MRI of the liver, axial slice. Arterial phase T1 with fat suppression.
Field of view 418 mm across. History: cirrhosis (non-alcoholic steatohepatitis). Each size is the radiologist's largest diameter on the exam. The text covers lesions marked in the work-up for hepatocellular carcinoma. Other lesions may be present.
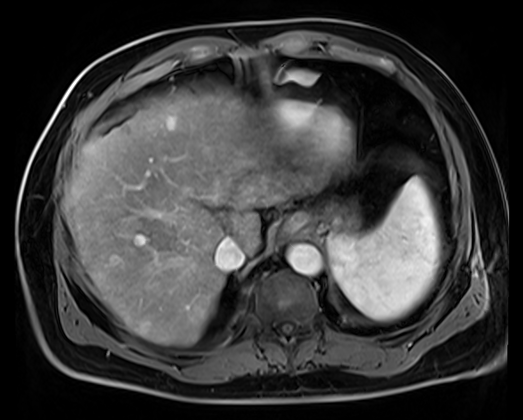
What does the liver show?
A segment 2 nodule is seen. It is hyperenhancing in the arterial phase. It is cut away from its widest part here.